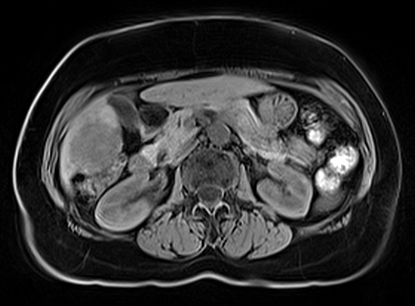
MRI of the liver, axial slice.
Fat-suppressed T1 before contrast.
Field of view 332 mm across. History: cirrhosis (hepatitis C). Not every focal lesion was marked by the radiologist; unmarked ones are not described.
This image shows a 47 mm lesion in segment V. It is darker than the liver on pre-contrast T1.
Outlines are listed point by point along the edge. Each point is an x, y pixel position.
Outline of the lesion: 88,124 117,126 120,133 119,152 108,166 96,172 84,172 76,168 69,159 69,146 71,144 71,136 78,128.